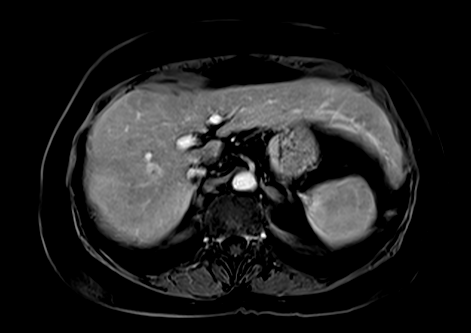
Liver MRI, axial slice.
Fat-suppressed T1, portal venous phase.
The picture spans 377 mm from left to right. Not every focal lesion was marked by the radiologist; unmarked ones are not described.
This image shows a 16 mm lesion in segment VIII. It does not wash out in the portal venous phase and is bordered by an enhancing capsule.
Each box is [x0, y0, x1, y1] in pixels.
Position of the lesion: [148, 163, 160, 177].